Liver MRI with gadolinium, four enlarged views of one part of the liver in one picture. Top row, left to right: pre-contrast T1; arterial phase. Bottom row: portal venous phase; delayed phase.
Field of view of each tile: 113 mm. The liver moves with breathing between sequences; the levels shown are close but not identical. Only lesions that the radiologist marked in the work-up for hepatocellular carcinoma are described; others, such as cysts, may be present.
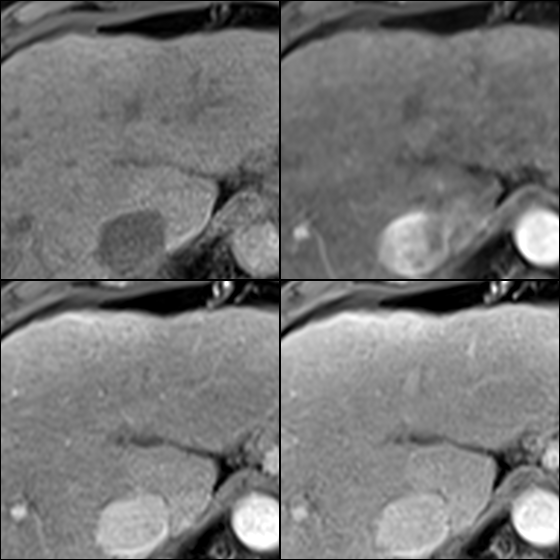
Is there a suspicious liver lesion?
There is a lesion of 16 mm in segment 4. It is slightly brighter than the liver on pre-contrast T1. It is hyperintense in the arterial phase. It has no correlate in the portal venous phase or in the delayed phase.
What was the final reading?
16 mm segment 4 lesion. Major features: arterial phase hyperenhancement. LI-RADS LR-3. The radiologist's working diagnosis was a dysplastic nodule.